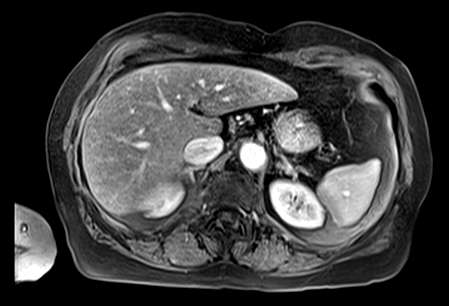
Liver MRI, transverse image.
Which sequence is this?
Portal venous phase T1 with fat suppression.
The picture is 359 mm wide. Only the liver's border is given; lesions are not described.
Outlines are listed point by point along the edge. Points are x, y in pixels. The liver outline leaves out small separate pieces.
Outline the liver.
The outline of the liver runs through 150,63 193,63 195,65 233,66 235,68 242,68 270,77 276,77 291,84 297,92 297,96 294,101 255,108 247,113 221,114 220,117 224,123 223,129 220,132 220,135 223,138 223,146 218,151 191,166 181,185 160,205 151,209 144,215 114,215 107,211 93,197 83,177 83,165 81,163 81,131 87,119 90,107 107,84 119,75 133,71 142,65 148,65.